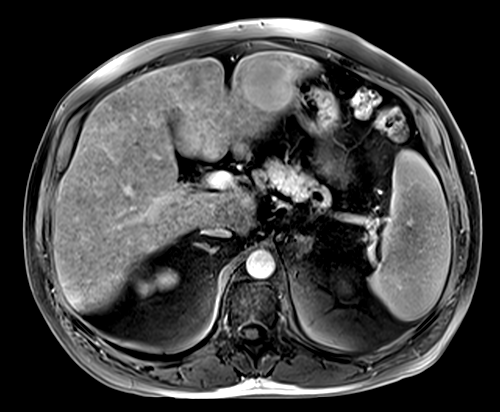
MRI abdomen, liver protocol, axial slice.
Fat-suppressed T1, delayed phase.
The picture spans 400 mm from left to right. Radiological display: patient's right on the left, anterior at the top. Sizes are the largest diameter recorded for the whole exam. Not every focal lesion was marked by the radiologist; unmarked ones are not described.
This image shows a lesion of 42 mm in segment III. It is about isointense to the liver in the delayed phase and is bordered by an enhancing capsule. The radiologist also recorded washout in the delayed phase, which is at most subtle on this image.
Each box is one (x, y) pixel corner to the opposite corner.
The lesion lies within (245, 61) to (290, 109). Reading of the full exam: LI-RADS LR-5. Diagnosed as hepatocellular carcinoma on imaging.